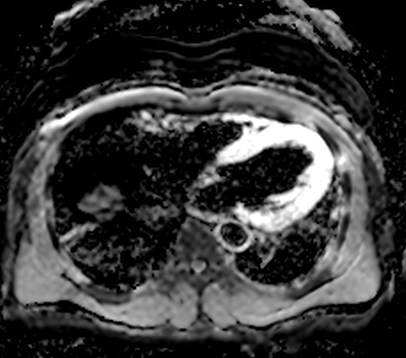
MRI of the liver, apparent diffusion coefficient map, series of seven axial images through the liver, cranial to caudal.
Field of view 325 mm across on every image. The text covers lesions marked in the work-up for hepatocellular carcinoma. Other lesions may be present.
Image 1
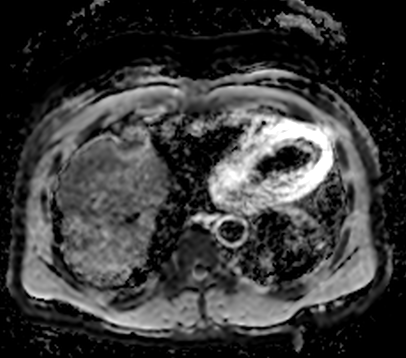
Image 2
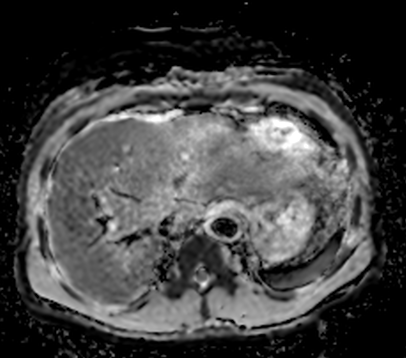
Image 3
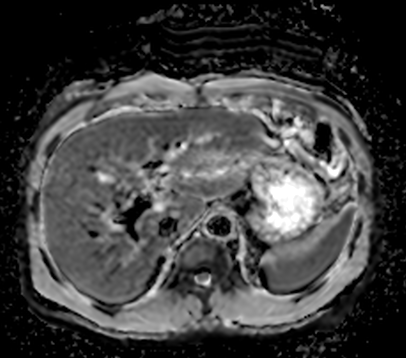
Image 4
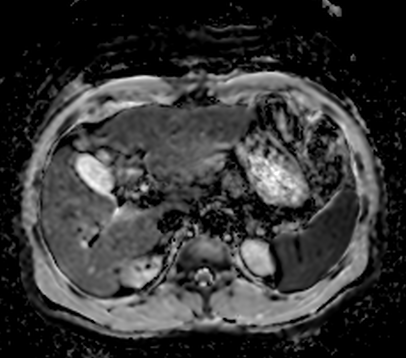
Image 5
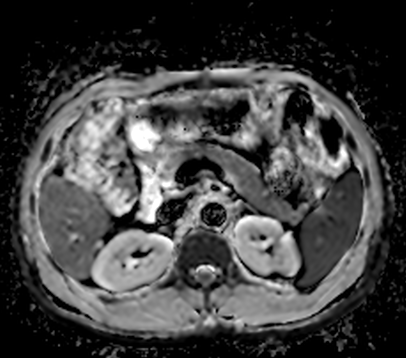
Image 6
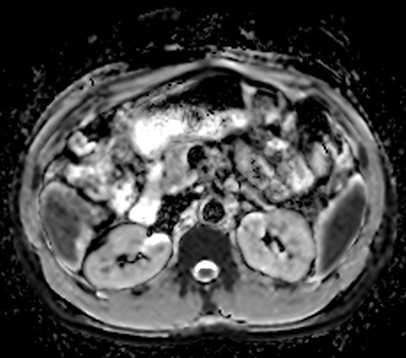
Image 7
Impression: No HCC was found on this exam. Background: cirrhosis.